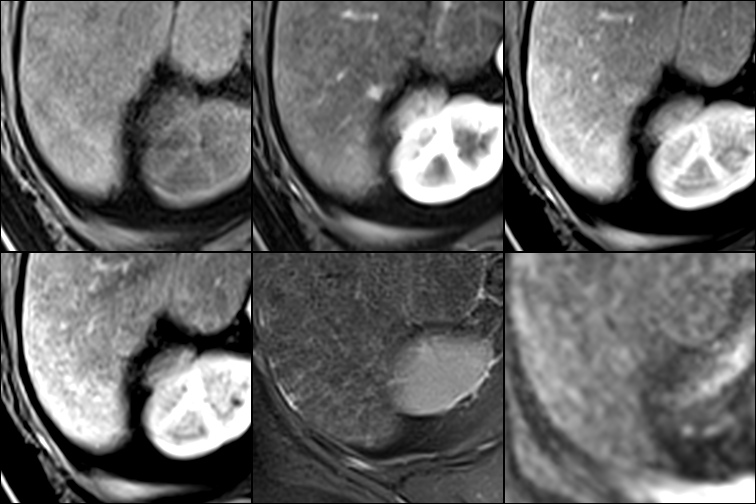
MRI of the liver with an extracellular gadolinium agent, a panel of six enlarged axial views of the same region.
Tiles from left to right. Upper row: pre-contrast T1; arterial phase; portal venous phase. Lower row: delayed phase; fat-suppressed T2; high-b DWI.
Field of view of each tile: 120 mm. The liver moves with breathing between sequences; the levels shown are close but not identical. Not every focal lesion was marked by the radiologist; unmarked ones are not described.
FINDINGS: A nodule of 12 mm in segment 6 is seen. It enhances more than the liver in the arterial phase. It has nearly the same signal as the liver in the portal venous phase and shows no capsule. It is about isointense to the liver in the delayed phase. It has high signal on T2. It is not visible on pre-contrast T1 or on high b-value diffusion. Washout was recorded for this lesion and is subtle at most on these views.
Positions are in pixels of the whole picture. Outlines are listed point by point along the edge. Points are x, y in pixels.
On the portal venous phase tile, the outline of the nodule runs through 622,82 628,82 637,91 637,97 628,100 619,91 619,85.
Impression: 12 mm segment 6 nodule. LI-RADS LR-5. HCC by imaging criteria.